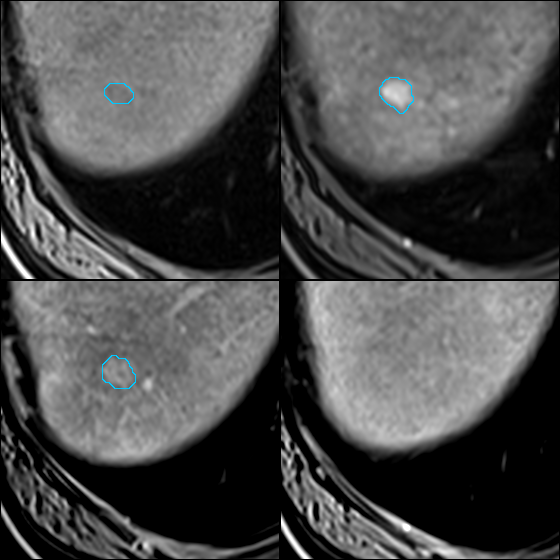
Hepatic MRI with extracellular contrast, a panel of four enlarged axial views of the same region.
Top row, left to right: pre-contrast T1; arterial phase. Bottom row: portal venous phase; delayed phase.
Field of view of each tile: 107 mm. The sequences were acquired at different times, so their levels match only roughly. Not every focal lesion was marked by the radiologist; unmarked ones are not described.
This image shows a lesion of 1.3 cm in segment VII. It is hypointense on pre-contrast T1. It is hyperenhancing in the arterial phase. It remains hyperintense to the liver in the portal venous phase without washout and has no enhancing capsule. It cannot be told from the liver in the delayed phase.
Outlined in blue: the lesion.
LR-2 (probably benign). Recorded as a hemangioma.